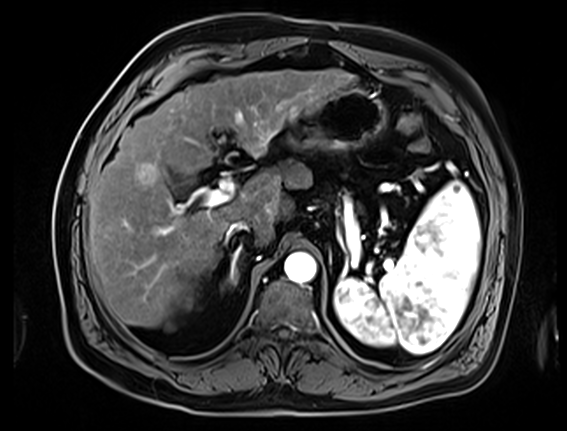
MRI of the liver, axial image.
Arterial phase T1 with fat suppression.
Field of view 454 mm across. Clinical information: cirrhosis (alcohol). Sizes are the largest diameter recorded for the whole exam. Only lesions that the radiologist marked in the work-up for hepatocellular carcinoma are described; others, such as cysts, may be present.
48 mm segment 5 lesion. It is hyperenhancing in the arterial phase. This slice passes off its center. Reading of the full exam: LR-5, definitely HCC. Biopsy: well differentiated hepatocellular carcinoma.